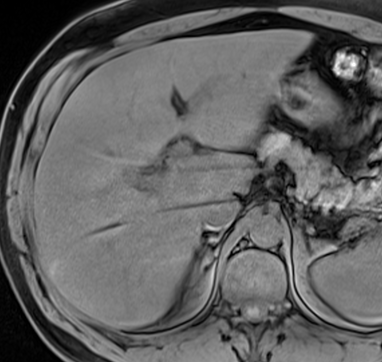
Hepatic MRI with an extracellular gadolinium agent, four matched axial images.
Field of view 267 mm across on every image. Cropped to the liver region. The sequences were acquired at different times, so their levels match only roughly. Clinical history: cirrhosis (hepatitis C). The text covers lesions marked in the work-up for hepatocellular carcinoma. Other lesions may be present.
1. Pre-contrast T1 with fat suppression. A lesion of 7.0 cm in segment 1 has nearly the same signal as the liver on pre-contrast T1.
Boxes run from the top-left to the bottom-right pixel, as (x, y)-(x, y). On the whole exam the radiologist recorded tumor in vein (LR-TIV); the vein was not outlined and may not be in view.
Bounding box of the lesion in segment 1: (162, 155)-(250, 211).
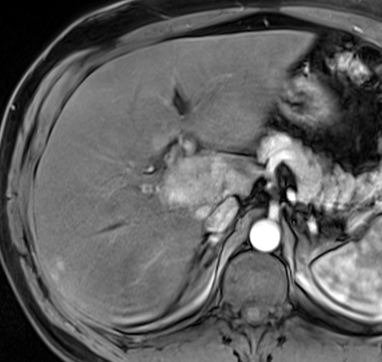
2. Arterial phase T1 with fat suppression. The lesion in segment 1 is hyperenhancing in the arterial phase. Bounding box of the lesion in segment 1: (159, 155)-(250, 218).
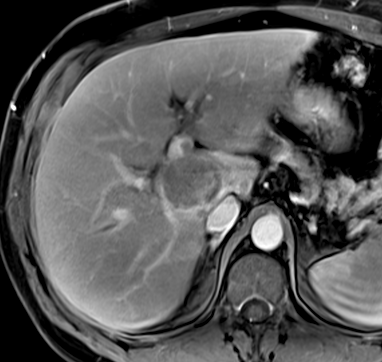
3. T1 fat-sat after contrast, portal venous phase. The lesion in segment 1 shows washout in the portal venous phase and is bordered by an enhancing capsule. Bounding box of the lesion in segment 1: (164, 141)-(252, 214).
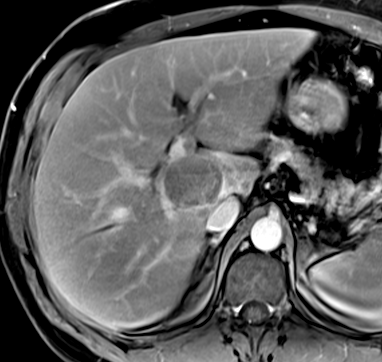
4. Delayed phase T1 with fat suppression. The lesion in segment 1 shows washout in the delayed phase and is bordered by an enhancing capsule. Bounding box of the lesion in segment 1: (163, 139)-(257, 213).
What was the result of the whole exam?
7.0 cm segment 1 lesion. Further features on the exam: mosaic architecture. Recorded diagnosis: HCC. Another marked finding is a 1.9 cm segment 7 lesion (LR-5, biopsy-proven HCC).